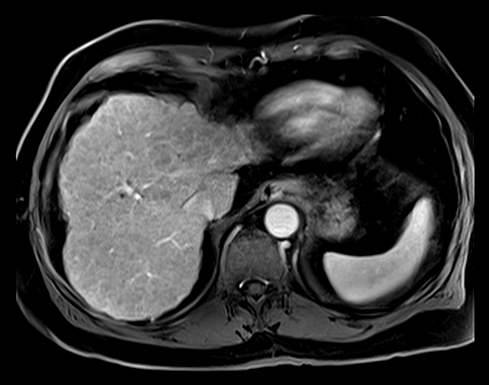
Hepatic MRI, transverse image.
T1 fat-sat after contrast, portal venous phase.
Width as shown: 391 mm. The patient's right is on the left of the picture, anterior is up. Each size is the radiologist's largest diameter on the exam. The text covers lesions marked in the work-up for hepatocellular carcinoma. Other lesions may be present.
An observation of 31 mm in segment 4 is seen. It shows washout in the portal venous phase and has an enhancing capsule.
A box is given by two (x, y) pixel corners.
Position of the observation: (148, 144)-(177, 172). Reading of the full exam: LR-5, definitely HCC. Diagnosed as hepatocellular carcinoma on imaging.